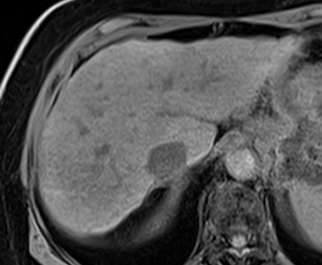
Hepatic MRI with extracellular contrast, six matched axial images.
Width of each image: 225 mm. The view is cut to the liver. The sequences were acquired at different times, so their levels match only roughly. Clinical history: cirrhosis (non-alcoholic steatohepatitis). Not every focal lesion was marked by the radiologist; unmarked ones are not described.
Image 1 of 6: Fat-suppressed T1 before contrast. A 16 mm segment IV lesion is mildly hyperintense on pre-contrast T1.
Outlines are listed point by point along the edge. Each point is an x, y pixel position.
The outline of the lesion runs through 169,93 178,93 180,97 179,102 169,102 165,98 165,95.
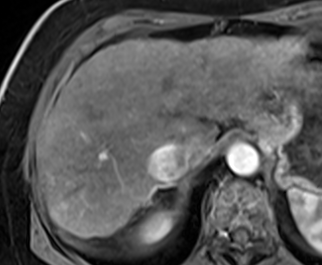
Image 2 of 6: T1 fat-sat after contrast, arterial phase. The lesion is hyperintense in the arterial phase. Outline of the lesion: 175,89 180,92 181,96 174,106 167,107 166,101 171,92.
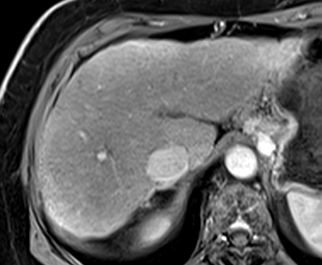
Image 3 of 6: Portal venous phase T1 with fat suppression. The lesion cannot be told from the liver in the portal venous phase.
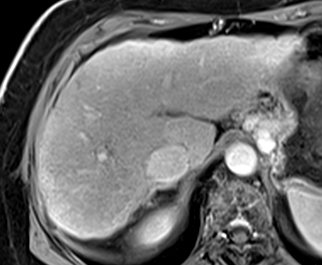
Image 4 of 6: Delayed phase T1 with fat suppression. The lesion is not visible in the delayed phase.
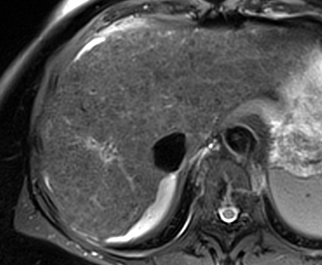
Image 5 of 6: T2 with fat suppression. The lesion cannot be told from the liver on T2.
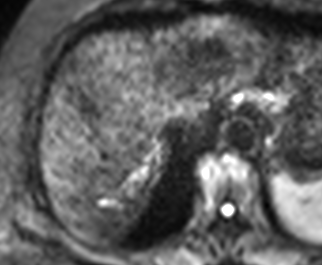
Image 6 of 6: DWI at high b-value (b = 800). The lesion cannot be told from the liver on high b-value diffusion.
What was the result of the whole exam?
16 mm lesion in segment IV. Major LI-RADS features recorded: arterial phase hyperenhancement. LR-3, intermediate probability of malignancy. The radiologist's working diagnosis was a dysplastic nodule.